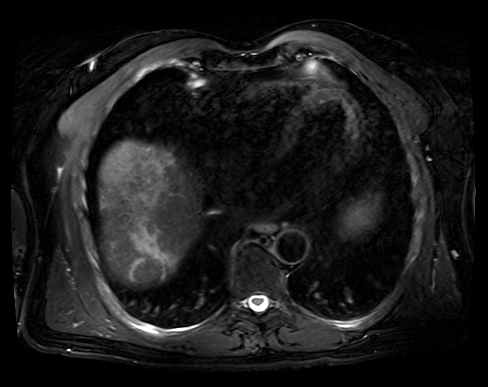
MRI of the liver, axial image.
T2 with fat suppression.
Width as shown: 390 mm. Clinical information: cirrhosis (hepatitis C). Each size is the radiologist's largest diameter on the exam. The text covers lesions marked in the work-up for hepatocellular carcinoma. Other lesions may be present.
Description: There is a lesion of 7.0 cm in segment 8. It is mildly hyperintense on T2.
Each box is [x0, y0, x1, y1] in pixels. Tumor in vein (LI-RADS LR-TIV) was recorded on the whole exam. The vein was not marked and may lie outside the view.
The lesion lies within [103, 143, 165, 203].
IMPRESSION: Recorded diagnosis: HCC.